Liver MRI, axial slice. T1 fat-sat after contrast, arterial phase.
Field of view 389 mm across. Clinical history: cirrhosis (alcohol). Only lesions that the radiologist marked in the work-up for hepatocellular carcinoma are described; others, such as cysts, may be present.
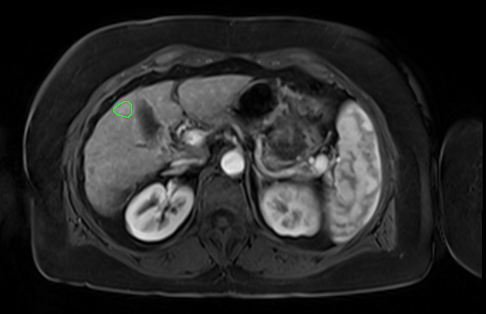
- Findings: There is a lesion of 1.3 cm in segment 5. It shows arterial phase hyperenhancement.
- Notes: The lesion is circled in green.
- Impression: On the whole exam it was read as LR-4 (probably HCC). Biopsy showed well differentiated hepatocellular carcinoma.